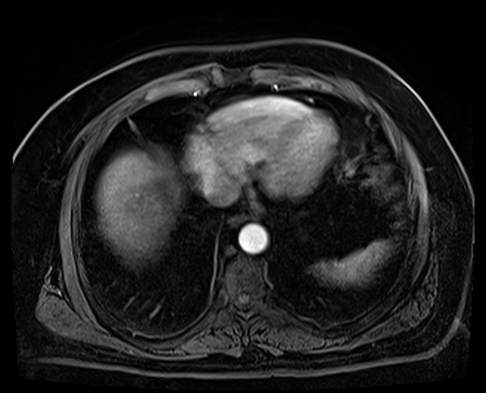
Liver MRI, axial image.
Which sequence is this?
Fat-suppressed T1, arterial phase.
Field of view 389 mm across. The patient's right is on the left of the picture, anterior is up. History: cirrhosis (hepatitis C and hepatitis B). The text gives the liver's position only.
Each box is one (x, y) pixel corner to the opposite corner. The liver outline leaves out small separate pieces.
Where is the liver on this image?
The liver lies within (102, 154) to (175, 254).